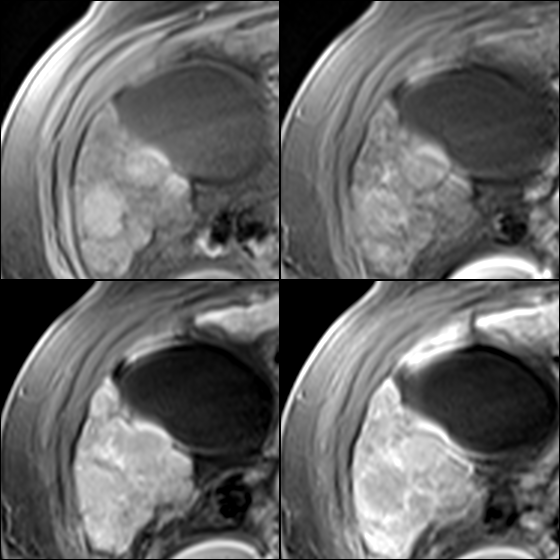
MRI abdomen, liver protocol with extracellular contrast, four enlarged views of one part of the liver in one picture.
Top row, left to right: pre-contrast T1; arterial phase. Bottom row: portal venous phase; delayed phase.
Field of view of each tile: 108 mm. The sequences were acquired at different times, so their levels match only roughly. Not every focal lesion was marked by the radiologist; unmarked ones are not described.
This image shows an 18 mm segment 6 lesion. It is brighter than the liver on pre-contrast T1. It is brighter than the liver in the arterial phase. It is about isointense to the liver in the delayed phase and shows no capsule. It has no correlate in the portal venous phase. Washout in the delayed phase was recorded for this lesion and is subtle at most on these views.
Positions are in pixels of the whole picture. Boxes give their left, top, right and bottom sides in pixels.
Position of the 18 mm lesion in segment 6 on the arterial phase tile: left=407, top=146, right=448, bottom=186. On the delayed phase tile, the 18 mm lesion in segment 6 lies within left=407, top=425, right=447, bottom=466. Major features: arterial phase hyperenhancement and washout. LR-5, definitely HCC. HCC by imaging criteria. Another marked finding is a 21 mm segment 6 lesion (LR-5, HCC by imaging).